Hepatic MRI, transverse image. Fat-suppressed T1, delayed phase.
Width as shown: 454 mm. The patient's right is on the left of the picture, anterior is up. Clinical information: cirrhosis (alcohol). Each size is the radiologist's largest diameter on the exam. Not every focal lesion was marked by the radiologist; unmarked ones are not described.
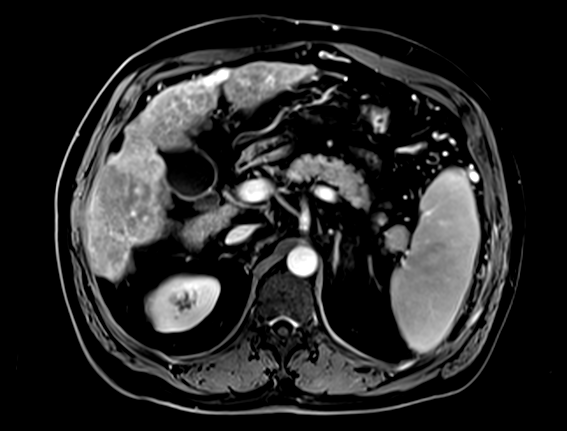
A mass of 4.8 cm in segment V is seen. It is brighter than the liver in the delayed phase. An enhancing capsule in the delayed phase was recorded for this lesion. Washout in the delayed phase was recorded for this lesion but is not obvious on this image.
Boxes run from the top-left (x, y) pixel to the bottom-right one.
Position of the mass: (110, 145) to (164, 181). With all sequences, the radiologist's category is LR-5, definitely HCC. Biopsy: well differentiated hepatocellular carcinoma.